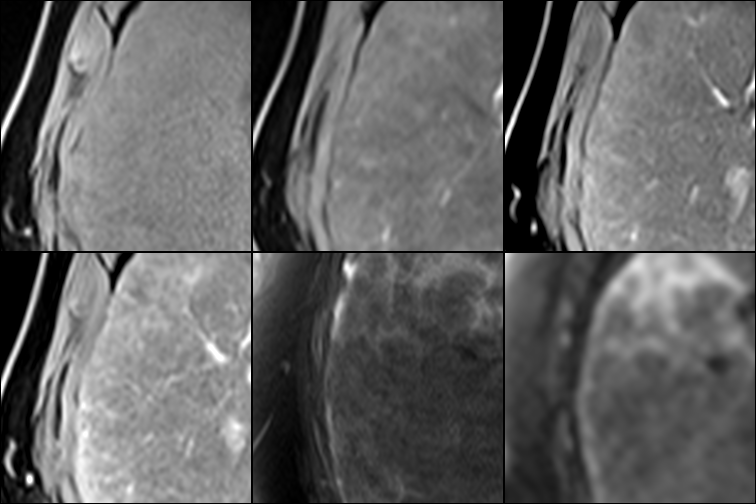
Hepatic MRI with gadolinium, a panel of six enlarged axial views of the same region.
Tiles from left to right. Upper row: pre-contrast T1; arterial phase; portal venous phase. Lower row: delayed phase; fat-suppressed T2; high-b DWI.
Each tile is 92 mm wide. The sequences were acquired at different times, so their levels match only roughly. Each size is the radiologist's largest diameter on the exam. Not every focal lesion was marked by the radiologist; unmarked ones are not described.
IMPRESSION: No hepatocellular carcinoma was diagnosed in this patient. The liver is cirrhotic.